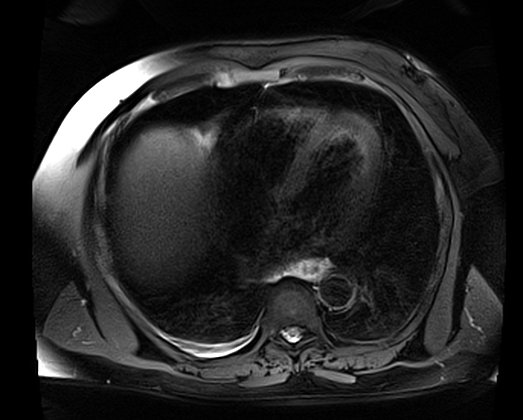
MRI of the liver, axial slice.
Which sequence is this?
T2 with fat suppression.
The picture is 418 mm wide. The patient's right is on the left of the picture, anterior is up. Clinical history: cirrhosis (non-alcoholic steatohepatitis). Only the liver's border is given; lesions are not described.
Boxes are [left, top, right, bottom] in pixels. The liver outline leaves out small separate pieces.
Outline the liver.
The liver lies within [125, 131, 199, 273].